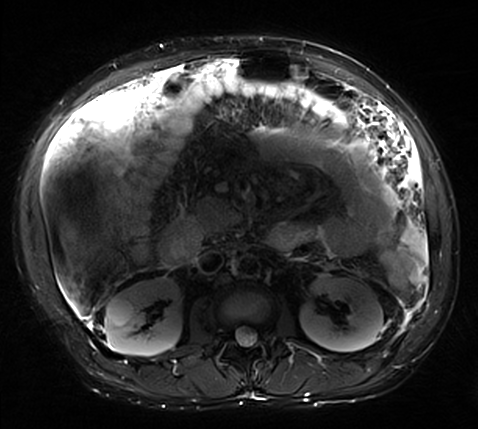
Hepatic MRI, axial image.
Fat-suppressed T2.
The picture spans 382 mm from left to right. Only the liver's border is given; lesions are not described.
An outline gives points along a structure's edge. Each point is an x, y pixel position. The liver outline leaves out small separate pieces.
The liver's border passes through 62,217 75,225 73,246 70,250 65,247 60,236 60,221.